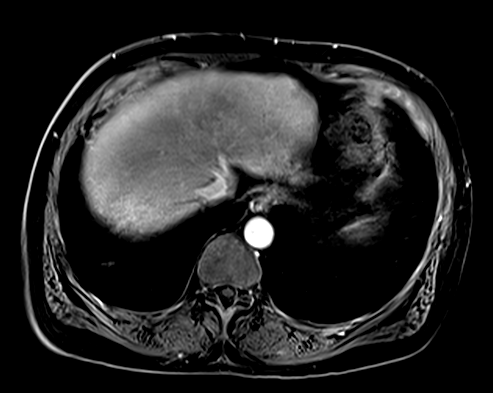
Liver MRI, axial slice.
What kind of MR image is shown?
Portal venous phase T1 with fat suppression.
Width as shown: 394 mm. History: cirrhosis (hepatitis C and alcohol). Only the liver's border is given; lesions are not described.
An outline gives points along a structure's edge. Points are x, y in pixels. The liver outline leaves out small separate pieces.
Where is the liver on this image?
Liver outline: (193, 72) (214, 72) (216, 74) (224, 75) (242, 75) (244, 77) (276, 77) (293, 83) (306, 93) (312, 101) (315, 113) (315, 130) (312, 138) (312, 144) (310, 146) (310, 178) (306, 182) (300, 183) (290, 181) (288, 179) (273, 178) (270, 176) (257, 176) (251, 173) (243, 165) (231, 160) (228, 167) (234, 176) (234, 193) (229, 195) (229, 187) (225, 178) (218, 176) (213, 179) (209, 179) (193, 188) (193, 191) (201, 199) (199, 206) (193, 212) (175, 220) (168, 226) (149, 234) (130, 235) (118, 232) (97, 215) (91, 202) (88, 190) (88, 163) (91, 146) (97, 135) (118, 110) (141, 91) (148, 88) (150, 85) (154, 85) (163, 80) (183, 74) (191, 74).